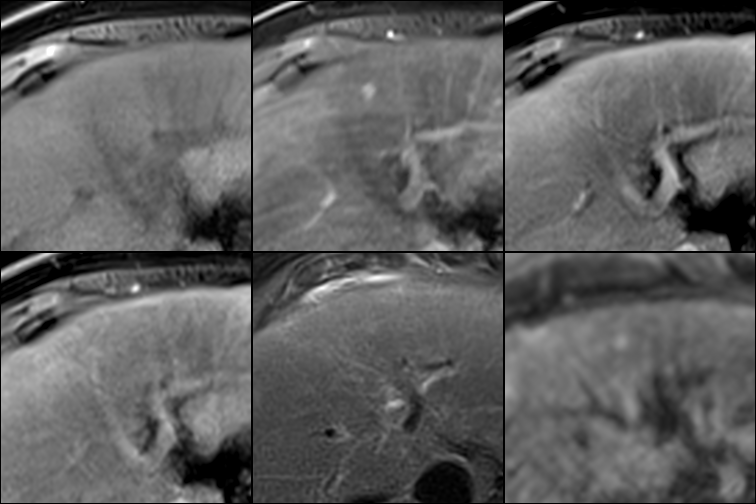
Hepatic MRI with extracellular contrast, six enlarged views of one part of the liver in one picture.
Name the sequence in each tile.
Top row, left to right: pre-contrast T1; arterial phase; portal venous phase. Bottom row: delayed phase; fat-suppressed T2; high-b DWI.
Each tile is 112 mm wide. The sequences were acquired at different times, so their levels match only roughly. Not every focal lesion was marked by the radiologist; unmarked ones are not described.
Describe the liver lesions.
There is a lesion of 9 mm in segment IV. It shows arterial phase hyperenhancement. It is about isointense to the liver in the portal venous phase and shows no capsule. It has high signal on high b-value diffusion. It cannot be told from the liver on pre-contrast T1, in the delayed phase or on T2. The radiologist also recorded washout in the portal venous phase, which is at most subtle on these views.
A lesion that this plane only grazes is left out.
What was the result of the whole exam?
9 mm lesion in segment IV. Major LI-RADS features recorded: arterial phase hyperenhancement and washout. LI-RADS LR-4. Recorded as a presumed dysplastic nodule; not diagnosed as HCC.